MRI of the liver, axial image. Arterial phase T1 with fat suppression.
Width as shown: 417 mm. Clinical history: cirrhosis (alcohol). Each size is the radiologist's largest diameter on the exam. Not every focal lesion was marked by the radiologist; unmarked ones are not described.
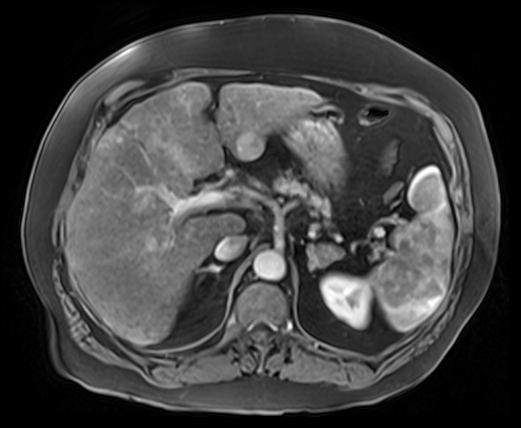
There is a 17 mm lesion in segment 6. It shows arterial phase hyperenhancement. This image shows a 25 mm lesion in segment 3. It is brighter than the liver in the arterial phase. Whole exam. The lesion in segment 6: LR-5, HCC by imaging. The lesion in segment 3: LR-5, HCC by imaging.